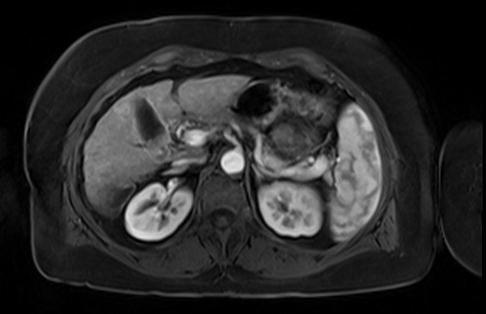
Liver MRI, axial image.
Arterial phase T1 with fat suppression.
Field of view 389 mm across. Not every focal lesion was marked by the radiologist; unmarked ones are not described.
An observation of 13 mm in segment V is seen. It enhances more than the liver in the arterial phase.